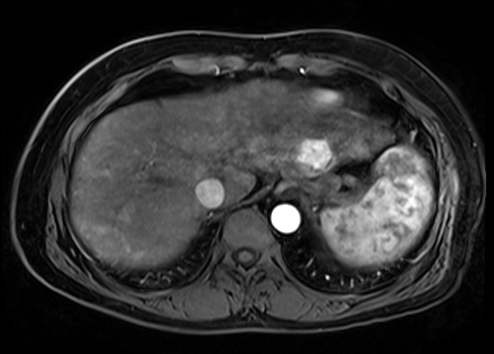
MRI of the liver, axial image.
Arterial phase T1 with fat suppression.
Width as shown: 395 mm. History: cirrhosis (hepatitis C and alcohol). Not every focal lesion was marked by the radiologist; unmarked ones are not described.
Observation of 37 mm in segment 2. It enhances more than the liver in the arterial phase. With all sequences, the radiologist's category is LI-RADS category LR-5 (definitely HCC). HCC by imaging criteria.